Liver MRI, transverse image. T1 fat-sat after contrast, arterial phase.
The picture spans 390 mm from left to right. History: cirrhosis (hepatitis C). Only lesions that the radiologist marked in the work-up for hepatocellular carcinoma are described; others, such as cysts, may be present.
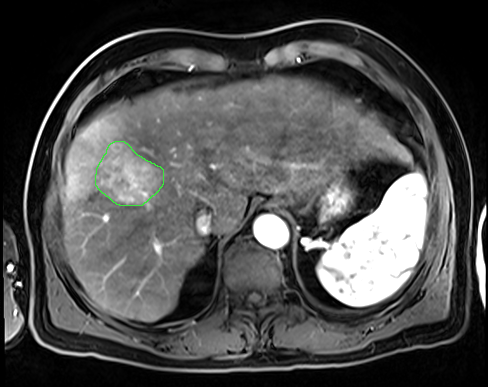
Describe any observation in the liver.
This image shows a mass of 7.0 cm in segment 8. It shows arterial phase hyperenhancement. It is cut away from its widest part here.
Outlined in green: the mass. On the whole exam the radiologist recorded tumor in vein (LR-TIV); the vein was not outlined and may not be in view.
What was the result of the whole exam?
Recorded diagnosis: HCC.